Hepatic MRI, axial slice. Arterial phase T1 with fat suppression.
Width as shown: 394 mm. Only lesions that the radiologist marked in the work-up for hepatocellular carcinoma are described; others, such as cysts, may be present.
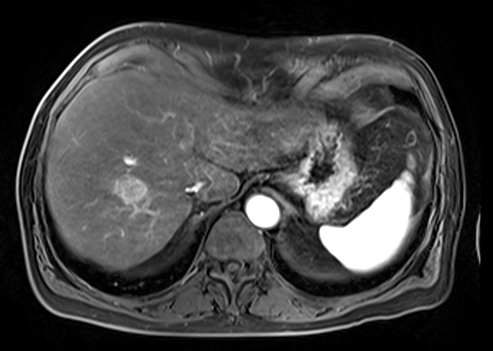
Findings: A 30 mm segment VII observation is seen. It shows arterial phase hyperenhancement.
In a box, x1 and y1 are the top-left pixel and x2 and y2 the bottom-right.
The observation lies within x1=115 y1=180 x2=145 y2=200.
Summary: On the whole exam it was read as LR-5 (definitely HCC). Biopsy: poorly differentiated hepatocellular carcinoma.